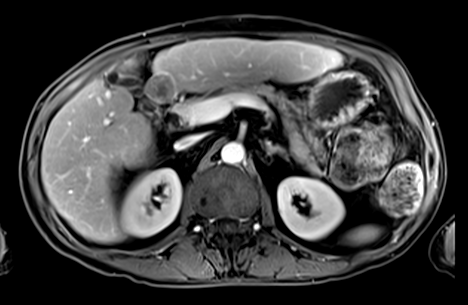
MRI of the liver, axial image.
Fat-suppressed T1, delayed phase.
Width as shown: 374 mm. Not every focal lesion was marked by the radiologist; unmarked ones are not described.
A 26 mm lesion in segment III is seen. It is darker than the liver in the delayed phase (washout). An enhancing capsule in the delayed phase was recorded for this lesion.
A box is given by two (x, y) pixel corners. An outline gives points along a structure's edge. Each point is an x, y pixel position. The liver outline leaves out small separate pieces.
Position of the lesion: (145, 72)-(178, 103). On the whole exam it was read as LI-RADS category LR-5 (definitely HCC). Biopsy: poorly differentiated hepatocellular carcinoma.
Liver outline: (203, 37) (249, 37) (261, 40) (291, 40) (298, 43) (309, 43) (338, 53) (341, 56) (341, 62) (335, 67) (314, 76) (278, 80) (255, 88) (233, 89) (231, 91) (179, 91) (171, 101) (151, 113) (156, 141) (154, 153) (148, 159) (127, 165) (122, 170) (126, 218) (129, 228) (129, 236) (125, 242) (120, 245) (107, 245) (93, 241) (78, 233) (57, 212) (44, 190) (41, 176) (41, 148) (51, 119) (75, 93) (93, 80) (107, 75) (123, 77) (128, 82) (131, 87) (132, 105) (135, 109) (136, 105) (138, 106) (142, 102) (140, 84) (130, 73) (135, 65) (152, 52) (171, 47) (182, 41).